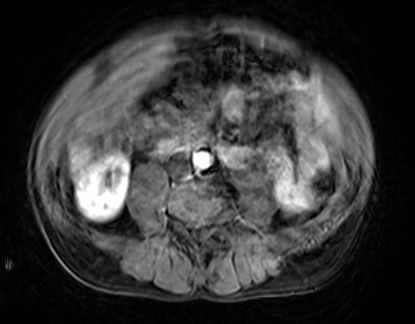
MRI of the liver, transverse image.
Arterial phase T1 with fat suppression.
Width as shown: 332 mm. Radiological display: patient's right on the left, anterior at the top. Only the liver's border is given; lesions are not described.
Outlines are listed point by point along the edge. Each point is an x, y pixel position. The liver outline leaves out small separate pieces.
The liver's border passes through 166,47 158,71 128,97 119,108 115,118 110,123 96,133 85,133 80,129 80,121 90,102 102,89 113,81 129,63 143,56 156,53.